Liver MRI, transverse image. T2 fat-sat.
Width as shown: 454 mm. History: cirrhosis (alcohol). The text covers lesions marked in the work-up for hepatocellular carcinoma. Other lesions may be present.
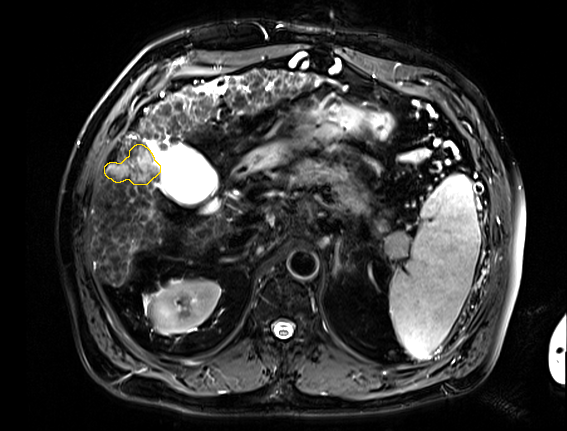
Reading: 4.8 cm mass in segment 5. It is mildly hyperintense on T2.
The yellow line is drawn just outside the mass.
Conclusion: On the whole exam it was read as LI-RADS category LR-5 (definitely HCC). Tissue diagnosis: well differentiated HCC.